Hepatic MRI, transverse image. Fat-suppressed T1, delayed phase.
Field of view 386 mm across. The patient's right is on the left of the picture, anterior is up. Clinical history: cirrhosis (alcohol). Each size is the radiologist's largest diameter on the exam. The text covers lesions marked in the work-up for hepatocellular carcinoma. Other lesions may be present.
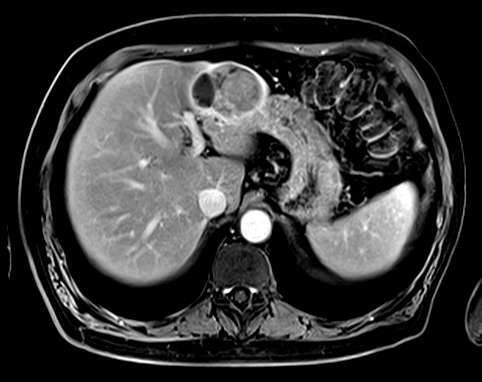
- Findings: A 62 mm lesion in segments 2 and 3 is seen. It washes out in the delayed phase and is bordered by an enhancing capsule.
- Impression: Reading of the full exam: LI-RADS category LR-5 (definitely HCC). HCC by imaging criteria.